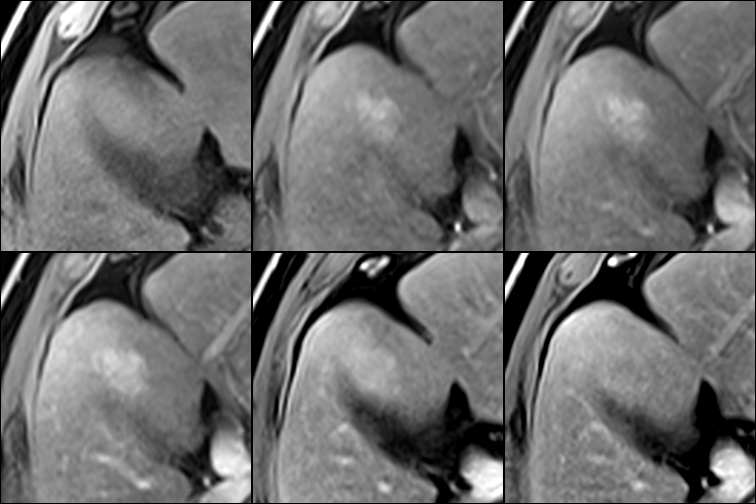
MRI of the liver with extracellular contrast, a panel of six enlarged axial views of the same region.
Top row, left to right: pre-contrast T1; arterial phase, first of three in one breath-hold; arterial phase, second of three in one breath-hold. Bottom row: arterial phase, third of three in one breath-hold; portal venous phase; delayed phase.
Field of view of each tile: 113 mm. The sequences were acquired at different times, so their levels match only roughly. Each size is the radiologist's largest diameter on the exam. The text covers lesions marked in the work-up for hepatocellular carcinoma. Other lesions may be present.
{"findings": "There is a 32 mm segment 4 lesion. It is visible on pre-contrast T1. It shows arterial phase hyperenhancement. It stays brighter than the liver in the portal venous phase (no washout). It is about isointense to the liver in the delayed phase and has an enhancing capsule. The radiologist also recorded washout in the delayed phase, which is at most subtle on these views.",
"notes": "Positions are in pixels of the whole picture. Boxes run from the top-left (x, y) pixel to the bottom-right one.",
"position": "On the delayed phase tile, the lesion lies within (602, 349) to (652, 391). On the third arterial phase tile, the lesion lies within (95, 351) to (146, 402).", "impression": "32 mm lesion in segment 4. Major features: arterial phase hyperenhancement, washout and an enhancing capsule. LR-5 (definitely HCC). HCC by imaging criteria."}